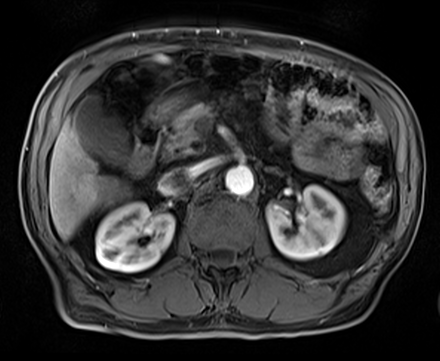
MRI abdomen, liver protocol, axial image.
Fat-suppressed T1, arterial phase.
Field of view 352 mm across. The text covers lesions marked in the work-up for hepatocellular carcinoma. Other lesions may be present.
- Findings: 30 mm lesion in segment V. It is brighter than the liver in the arterial phase.
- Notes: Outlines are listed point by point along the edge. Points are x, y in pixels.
- Position: The outline of the lesion runs through 82,173 90,173 95,176 95,190 97,194 95,197 95,202 89,206 80,205 78,203 77,194 75,192 75,180.
- Impression: With all sequences, the radiologist's category is LR-5, definitely HCC. Diagnosed as hepatocellular carcinoma on imaging.